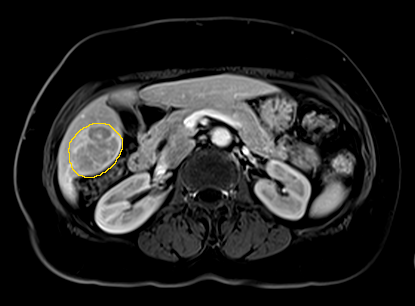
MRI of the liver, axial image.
Fat-suppressed T1, portal venous phase.
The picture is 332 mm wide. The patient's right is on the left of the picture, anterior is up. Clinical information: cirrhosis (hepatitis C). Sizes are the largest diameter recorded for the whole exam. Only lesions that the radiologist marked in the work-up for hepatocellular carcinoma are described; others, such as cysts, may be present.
This image shows a lesion of 47 mm in segment V. It washes out in the portal venous phase and is bordered by an enhancing capsule.
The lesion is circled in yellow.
On the whole exam it was read as LR-5 (definitely HCC). Biopsy: well differentiated hepatocellular carcinoma.